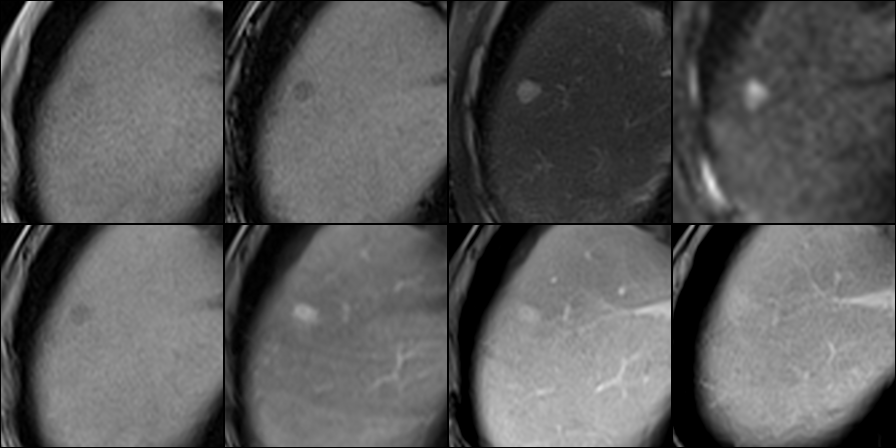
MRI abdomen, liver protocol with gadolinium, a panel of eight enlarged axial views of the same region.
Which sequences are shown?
Top row, left to right: in-phase T1; opposed-phase T1; fat-suppressed T2; high-b DWI. Bottom row: pre-contrast T1; arterial phase; portal venous phase; delayed phase.
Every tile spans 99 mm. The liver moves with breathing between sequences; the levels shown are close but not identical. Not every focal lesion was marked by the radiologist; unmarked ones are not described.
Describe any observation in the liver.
There is a 12 mm lesion in segment VII. It is hyperintense on T2. It is hyperintense on high b-value diffusion. It is hypointense on pre-contrast T1. It is hyperenhancing in the arterial phase. It does not wash out in the portal venous phase and has no enhancing capsule. It cannot be told from the liver in the delayed phase.
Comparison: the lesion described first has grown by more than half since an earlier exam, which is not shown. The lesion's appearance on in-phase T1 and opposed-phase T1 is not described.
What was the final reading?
12 mm lesion in segment VII. Major features: arterial phase hyperenhancement and threshold growth. LR-4, probably HCC. The major features alone would give LR-5; the radiologist chose one step lower. The radiologist's working diagnosis was a dysplastic nodule.